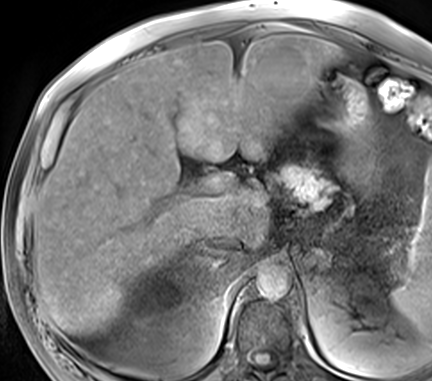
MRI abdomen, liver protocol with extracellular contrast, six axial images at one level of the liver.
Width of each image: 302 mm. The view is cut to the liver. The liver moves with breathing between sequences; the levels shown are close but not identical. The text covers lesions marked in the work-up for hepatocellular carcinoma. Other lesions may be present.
1. Pre-contrast T1 with fat suppression. A 42 mm segment III lesion has nearly the same signal as the liver on pre-contrast T1.
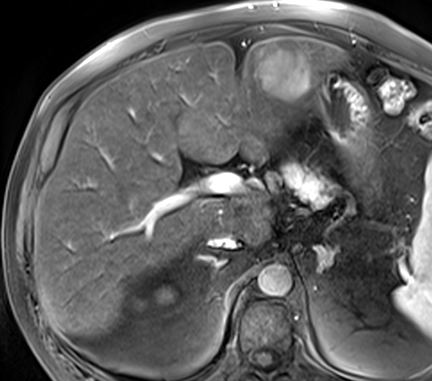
2. Fat-suppressed T1, arterial phase. The lesion shows arterial phase hyperenhancement.
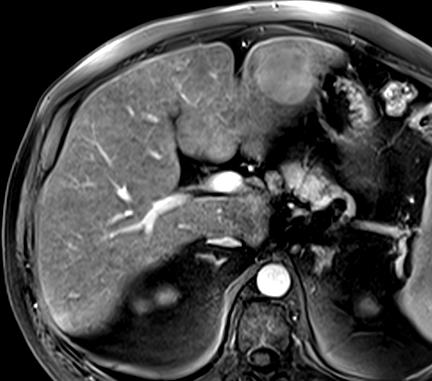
3. T1 fat-sat after contrast, portal venous phase. The lesion is brighter than the liver in the portal venous phase and has an enhancing capsule.
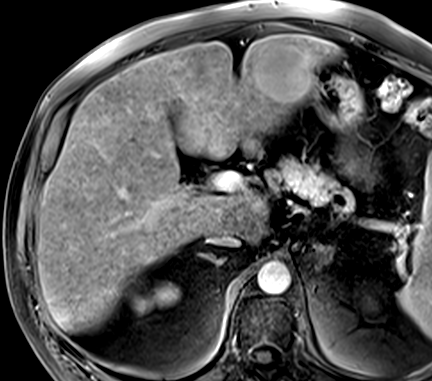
4. T1 fat-sat after contrast, delayed phase. The lesion is about isointense to the liver in the delayed phase and has an enhancing capsule.
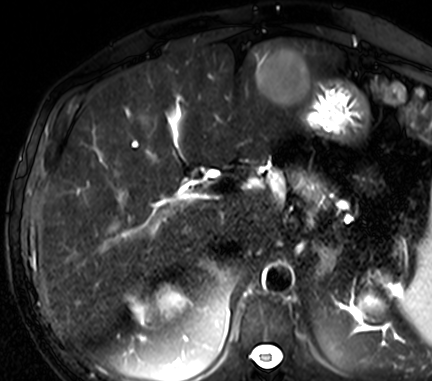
5. Fat-suppressed T2. The lesion is hyperintense on T2.
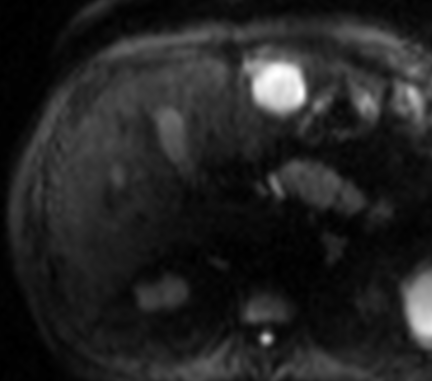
6. Diffusion-weighted, high b-value (b = 800). The lesion is much brighter than the liver on high b-value diffusion.
Washout was recorded for this lesion and is subtle at most on these images. LI-RADS LR-5. Diagnosed as hepatocellular carcinoma on imaging.